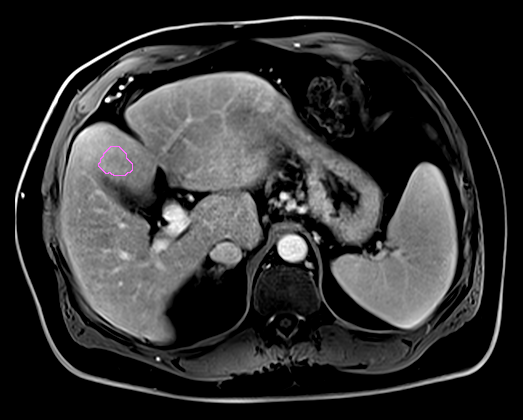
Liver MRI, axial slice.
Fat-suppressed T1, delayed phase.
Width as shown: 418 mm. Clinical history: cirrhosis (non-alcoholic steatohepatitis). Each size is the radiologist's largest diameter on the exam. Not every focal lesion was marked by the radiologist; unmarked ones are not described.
{"findings": "32 mm segment IV lesion. It has nearly the same signal as the liver in the delayed phase and is bordered by an enhancing capsule. It is cut away from its widest part here. The radiologist also recorded washout in the delayed phase, which is at most subtle on this image.",
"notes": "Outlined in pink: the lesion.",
"impression": "On the whole exam it was read as LR-5, definitely HCC. HCC by imaging criteria."}